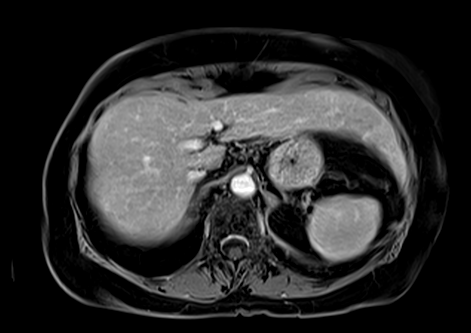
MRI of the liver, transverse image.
Delayed phase T1 with fat suppression.
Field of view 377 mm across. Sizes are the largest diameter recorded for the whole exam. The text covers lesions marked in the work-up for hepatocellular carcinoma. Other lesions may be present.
{"findings": "There is an observation of 16 mm in segment 8. It shows no washout in the delayed phase and is bordered by an enhancing capsule. This slice passes off its center."}